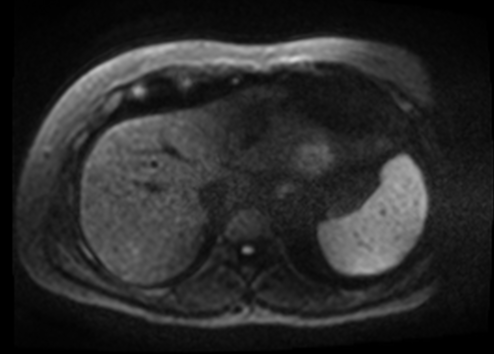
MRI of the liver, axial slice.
DWI at high b-value (b = 800).
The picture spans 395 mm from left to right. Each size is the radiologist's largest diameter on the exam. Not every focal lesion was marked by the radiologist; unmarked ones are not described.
A 37 mm observation in segment 2 is seen. It has high signal on high b-value diffusion. With all sequences, the radiologist's category is LR-5 (definitely HCC). Diagnosed as hepatocellular carcinoma on imaging.